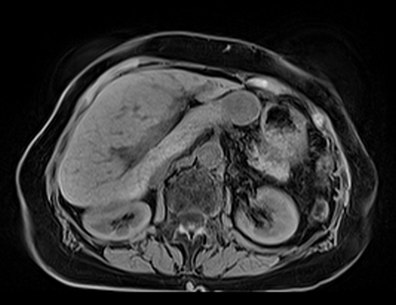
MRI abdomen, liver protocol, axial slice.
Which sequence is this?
Unenhanced T1 fat-sat.
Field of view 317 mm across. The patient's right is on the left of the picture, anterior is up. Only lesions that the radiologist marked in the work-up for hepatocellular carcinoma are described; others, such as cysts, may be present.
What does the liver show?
This image shows a lesion of 32 mm in the liver. It is hypointense on pre-contrast T1.
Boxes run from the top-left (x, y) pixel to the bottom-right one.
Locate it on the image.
The lesion lies within (222, 92) to (260, 123).
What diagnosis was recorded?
On the whole exam it was read as LI-RADS LR-5. Biopsy: moderately differentiated hepatocellular carcinoma.